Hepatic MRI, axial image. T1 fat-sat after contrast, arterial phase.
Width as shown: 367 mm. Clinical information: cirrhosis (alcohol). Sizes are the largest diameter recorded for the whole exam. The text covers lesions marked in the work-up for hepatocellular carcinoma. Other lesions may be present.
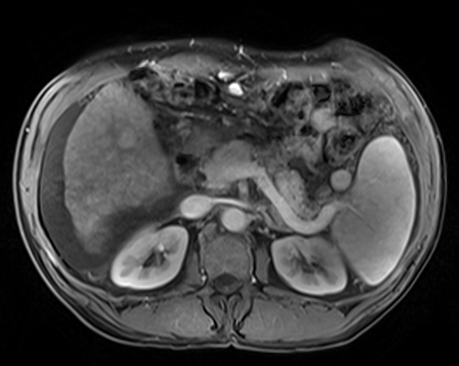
An 18 mm segment 5 lesion is seen. It is hyperintense in the arterial phase. On the whole exam it was read as LR-5, definitely HCC. HCC by imaging criteria.